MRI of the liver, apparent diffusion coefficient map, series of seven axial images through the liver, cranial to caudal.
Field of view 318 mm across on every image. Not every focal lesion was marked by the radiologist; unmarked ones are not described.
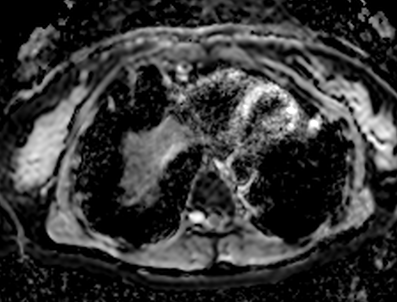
Image 1
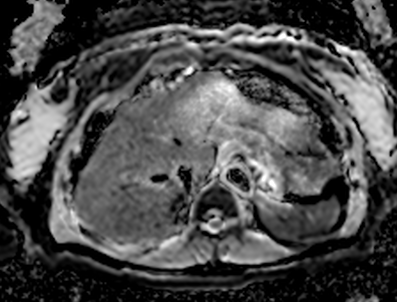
Image 2
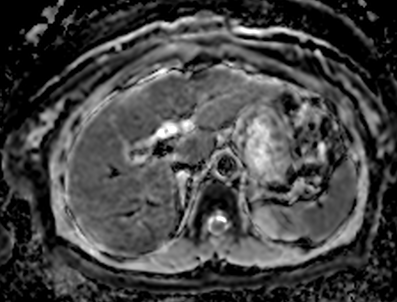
Image 3: A 1.4 cm lesion in segment 6 can be seen on the ADC map.
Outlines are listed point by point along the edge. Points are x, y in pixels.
The outline of the lesion runs through 112,220 117,220 124,224 125,229 119,230 118,227 113,226.
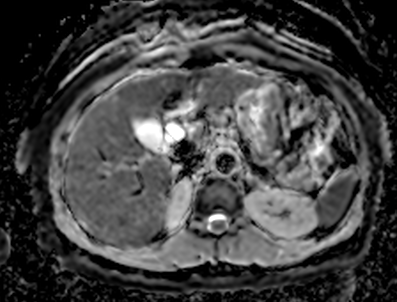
Image 4
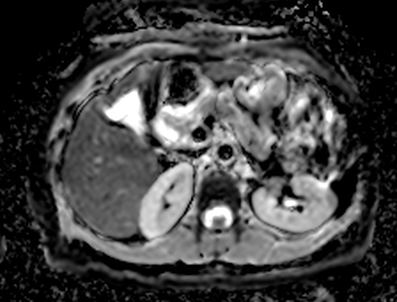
Image 5
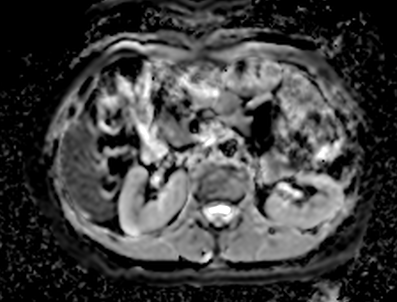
Image 6
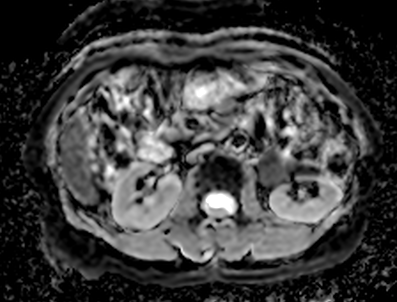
Image 7
{"impression": "One lesion marked on this exam: 1.4 cm segment 6 lesion, LR-M, biopsy-proven HCC. Recorded pattern: single tumor; Barcelona criteria: very early stage. Known cirrhosis. The radiologist recorded no cirrhotic distortion."}